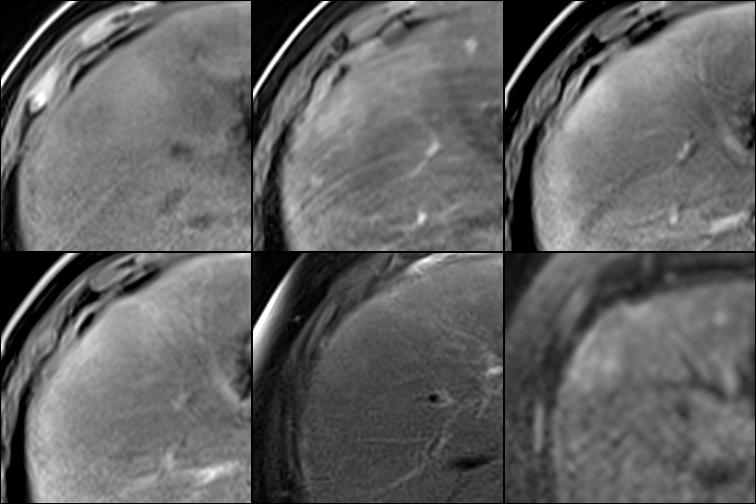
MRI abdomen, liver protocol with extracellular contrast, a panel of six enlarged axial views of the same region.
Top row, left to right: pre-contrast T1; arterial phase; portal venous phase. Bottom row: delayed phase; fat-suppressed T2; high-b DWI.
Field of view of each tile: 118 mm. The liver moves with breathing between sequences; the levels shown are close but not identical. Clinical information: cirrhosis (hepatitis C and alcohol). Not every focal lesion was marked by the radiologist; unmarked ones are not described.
Description: A 35 mm segment VIII observation is seen. It is about isointense to the liver on pre-contrast T1. It shows arterial phase hyperenhancement. It is brighter than the liver in the portal venous phase and has no enhancing capsule. It is brighter than the liver in the delayed phase. It is slightly brighter than the liver on T2. It is brighter than the liver on high b-value diffusion. The radiologist also recorded washout, which is hard to see on these views.
Summary: Observation of 35 mm in segment VIII. Major features: arterial phase hyperenhancement and washout. Also recorded: fat in the lesion. LR-5, definitely HCC. Biopsy: well differentiated hepatocellular carcinoma. Another marked finding is a 9 mm observation in segment IV (LR-4, presumed dysplastic nodule).